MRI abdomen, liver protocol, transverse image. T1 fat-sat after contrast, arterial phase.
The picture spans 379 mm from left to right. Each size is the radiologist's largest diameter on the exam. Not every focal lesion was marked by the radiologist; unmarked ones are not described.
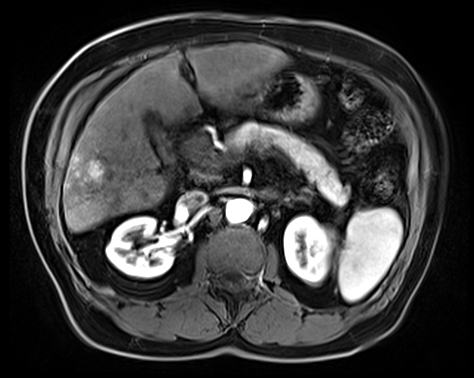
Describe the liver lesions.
Mass of 63 mm in segments 5, 6, 7 and 8. It shows arterial phase hyperenhancement.
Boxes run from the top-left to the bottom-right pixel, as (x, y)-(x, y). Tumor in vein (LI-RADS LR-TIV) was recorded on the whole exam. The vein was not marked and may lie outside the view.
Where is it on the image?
Bounding box of the mass: (66, 153)-(116, 201).
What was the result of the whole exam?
Biopsy showed hepatocellular carcinoma.